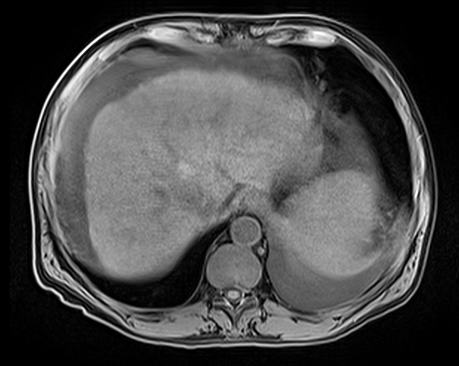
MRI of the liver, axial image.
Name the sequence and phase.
Fat-suppressed T1 before contrast.
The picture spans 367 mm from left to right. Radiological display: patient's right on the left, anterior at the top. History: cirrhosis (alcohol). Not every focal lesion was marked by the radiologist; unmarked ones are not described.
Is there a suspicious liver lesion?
Observation of 28 mm in segment VIII. It has low signal on pre-contrast T1. An observation of 24 mm in segment VIII is seen. It has high signal on pre-contrast T1. This slice passes off its center.
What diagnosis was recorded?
Whole exam. The 28 mm observation in segment VIII: LR-5, biopsy-proven HCC. The 24 mm observation in segment VIII: LR-5, biopsy-proven HCC.